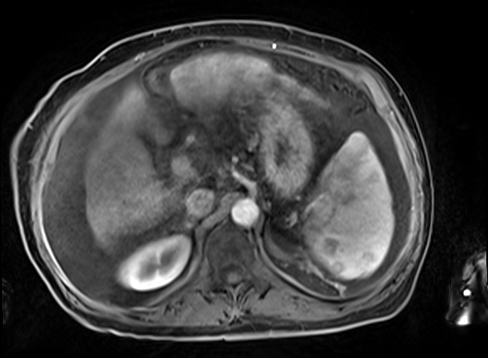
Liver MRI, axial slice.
T1 fat-sat after contrast, arterial phase.
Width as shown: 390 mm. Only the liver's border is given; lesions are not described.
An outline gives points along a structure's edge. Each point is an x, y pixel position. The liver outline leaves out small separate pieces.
The outline of the liver runs through 133,87 147,93 150,98 149,113 145,126 147,128 148,142 157,170 166,185 165,205 162,214 159,216 134,221 127,225 113,228 105,235 99,236 96,234 92,226 91,213 89,209 89,162 91,142 98,129. Another part of it: 199,54 251,55 267,61 271,68 264,72 252,71 241,73 239,75 241,92 233,103 225,106 211,106 206,101 198,99 192,106 187,107 182,105 175,96 170,83 170,75 178,63 179,58.